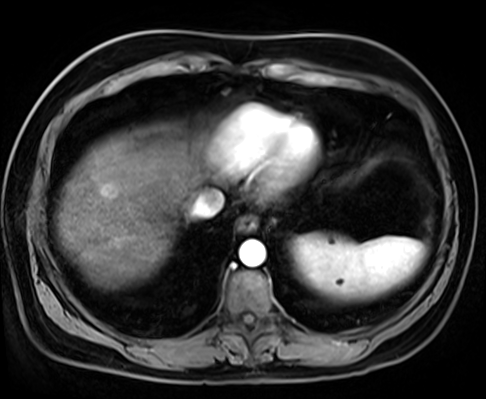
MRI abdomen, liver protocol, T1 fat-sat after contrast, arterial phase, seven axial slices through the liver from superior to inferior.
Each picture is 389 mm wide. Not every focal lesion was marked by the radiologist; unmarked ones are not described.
1. A nodule of 14 mm in segment VIII enhances more than the liver in the arterial phase.
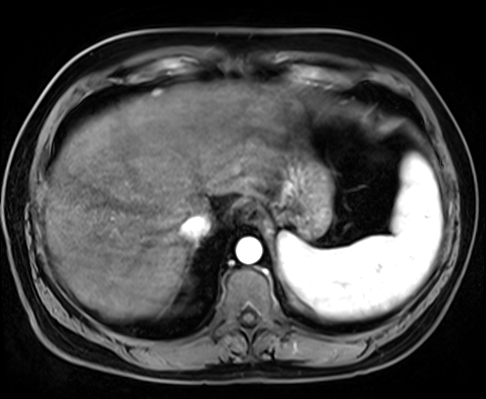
2.
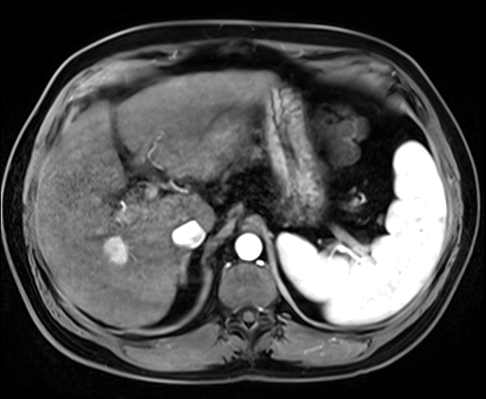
3. A nodule of 29 mm in segment VII is hyperenhancing in the arterial phase.
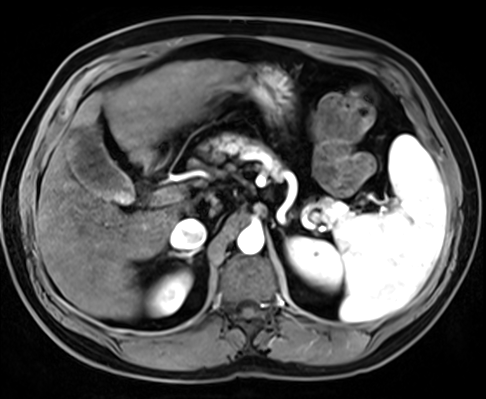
4.
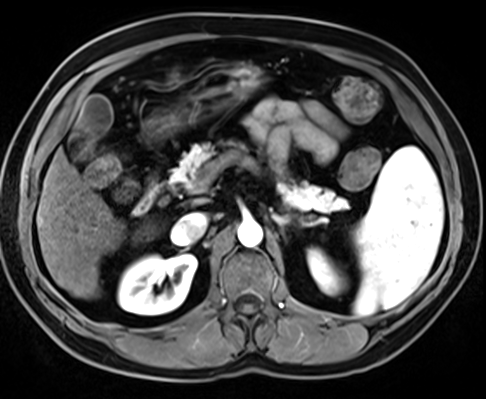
5.
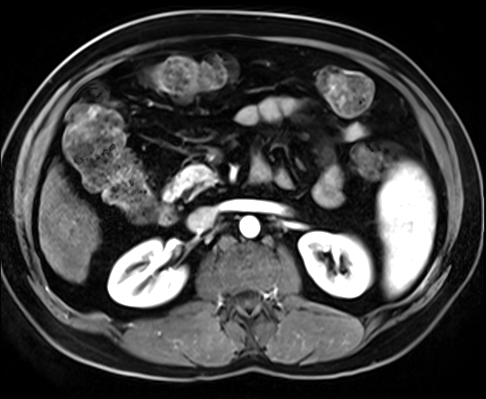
6.
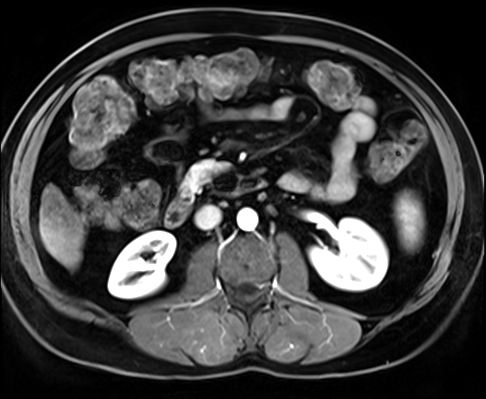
7.
Impression: Two lesions marked on this exam: nodule of 14 mm in segment VIII, LR-4, presumed dysplastic nodule; 29 mm nodule in segment VII, LR-5, HCC by imaging. Recorded pattern: multiple tumors; Barcelona criteria: early stage. Background: cirrhosis. The radiologist recorded moderate cirrhotic distortion and a nodular contour.